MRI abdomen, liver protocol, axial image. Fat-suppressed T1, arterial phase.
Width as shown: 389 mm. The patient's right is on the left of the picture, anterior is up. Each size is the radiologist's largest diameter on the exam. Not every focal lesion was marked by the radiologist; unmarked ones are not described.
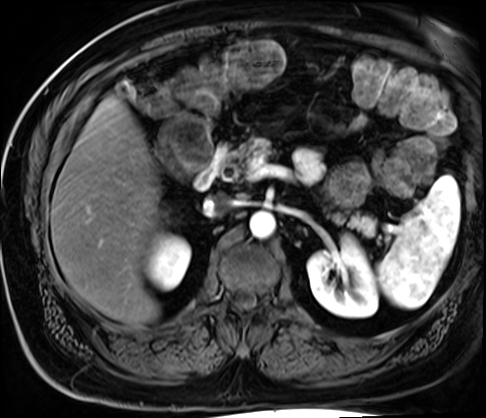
Impression: No hepatocellular carcinoma was diagnosed in this patient. Chronic liver disease without cirrhosis.
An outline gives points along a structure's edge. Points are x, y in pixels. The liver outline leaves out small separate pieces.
Liver outline: 111,97 123,102 125,107 138,123 147,146 150,160 155,170 156,182 159,190 155,224 147,248 144,252 142,265 143,286 160,309 160,314 154,320 150,321 136,321 120,318 86,297 78,289 64,268 53,240 53,211 55,208 60,178 88,125 96,116 102,104.